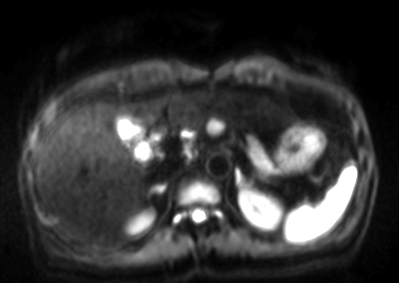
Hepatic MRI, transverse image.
DWI at high b-value (b = 600 s/mm²).
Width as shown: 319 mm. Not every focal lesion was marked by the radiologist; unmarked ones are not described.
Reading: This image shows an 18 mm nodule in segment III. It is markedly hyperintense on high b-value diffusion.
Summary: Reading of the full exam: LR-5 (definitely HCC). Tissue diagnosis: moderately differentiated HCC.